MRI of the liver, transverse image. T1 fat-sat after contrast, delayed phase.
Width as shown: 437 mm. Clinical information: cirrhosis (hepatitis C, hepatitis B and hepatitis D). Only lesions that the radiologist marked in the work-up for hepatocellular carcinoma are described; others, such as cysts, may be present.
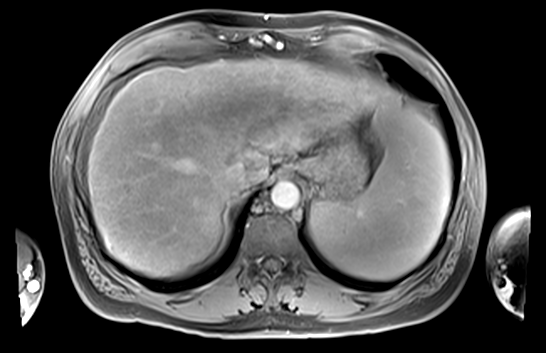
{"findings": "This image shows a lesion of 18 mm in segment 7. It is partly darker than the liver in the delayed phase (subtle washout). The radiologist also recorded an enhancing capsule in the delayed phase.",
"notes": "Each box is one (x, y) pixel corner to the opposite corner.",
"position": "The lesion lies within (121, 182) to (140, 197).", "impression": "With all sequences, the radiologist's category is LR-5, definitely HCC. HCC by imaging criteria."}